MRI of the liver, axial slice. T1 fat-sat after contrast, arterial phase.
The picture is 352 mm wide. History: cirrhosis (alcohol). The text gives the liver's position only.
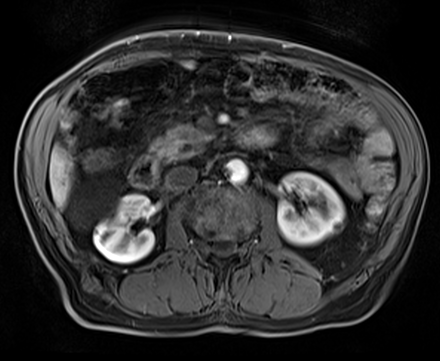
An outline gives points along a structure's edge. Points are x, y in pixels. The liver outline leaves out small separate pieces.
The liver's border passes through (55, 146) (68, 158) (68, 193) (67, 197) (59, 203) (52, 178) (52, 152).